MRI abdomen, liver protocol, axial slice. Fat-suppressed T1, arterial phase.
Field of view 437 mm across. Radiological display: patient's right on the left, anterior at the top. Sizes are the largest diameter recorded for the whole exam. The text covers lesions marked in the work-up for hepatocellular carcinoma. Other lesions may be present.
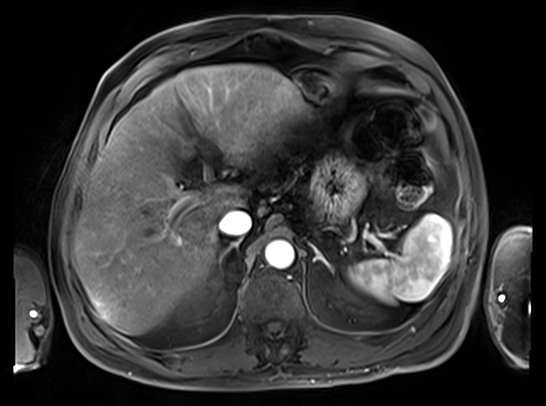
IMPRESSION: No hepatocellular carcinoma was diagnosed in this patient. Known cirrhosis.